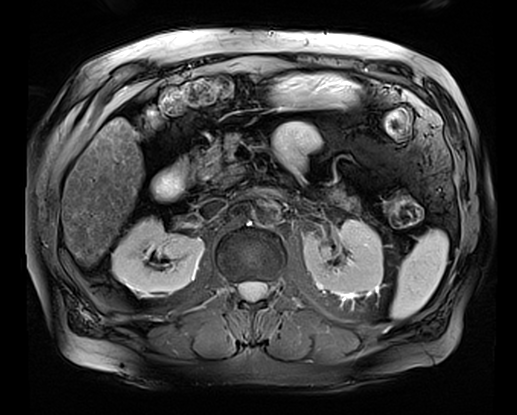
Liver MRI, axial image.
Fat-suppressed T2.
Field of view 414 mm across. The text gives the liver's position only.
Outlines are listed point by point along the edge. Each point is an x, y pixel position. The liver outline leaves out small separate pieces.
The liver's border passes through 117,117 123,117 131,125 132,131 135,134 135,141 142,158 142,167 137,180 137,192 126,212 122,224 100,256 96,260 88,263 79,257 66,234 66,188 74,169 82,160 86,151 95,139 98,138 100,131 111,120.